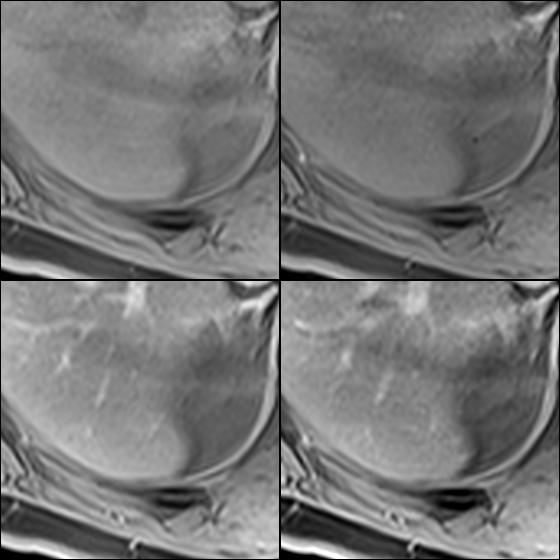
MRI of the liver with an extracellular gadolinium agent, a panel of four enlarged axial views of the same region.
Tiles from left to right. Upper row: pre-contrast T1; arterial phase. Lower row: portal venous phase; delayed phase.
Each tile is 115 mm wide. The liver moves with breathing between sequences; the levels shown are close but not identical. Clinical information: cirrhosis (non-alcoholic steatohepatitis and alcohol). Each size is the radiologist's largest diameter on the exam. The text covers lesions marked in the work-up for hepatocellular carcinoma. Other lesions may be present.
IMPRESSION: No HCC was found on this exam.